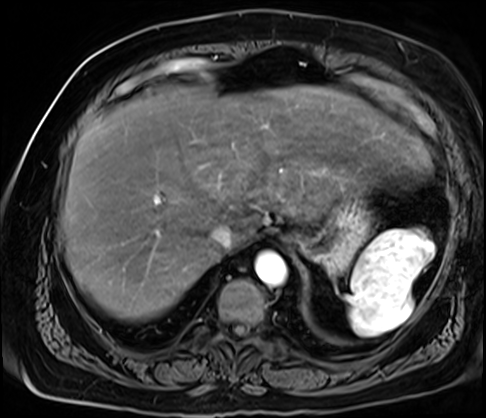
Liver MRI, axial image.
Arterial phase T1 with fat suppression.
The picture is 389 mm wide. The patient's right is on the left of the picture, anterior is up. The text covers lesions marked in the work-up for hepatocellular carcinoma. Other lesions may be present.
Impression: This patient had no HCC. No cirrhosis was recorded.
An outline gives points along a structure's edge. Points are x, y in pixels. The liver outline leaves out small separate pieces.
The outline of the liver runs through 297,88 314,89 353,99 381,111 417,140 425,150 434,171 431,184 417,191 403,194 385,192 335,199 318,213 300,219 282,219 274,215 263,214 260,216 261,219 255,233 238,246 232,247 230,227 227,224 218,224 208,231 207,236 225,251 205,267 171,305 158,315 146,320 120,320 105,306 91,299 85,293 73,277 68,264 66,250 67,222 64,213 79,137 113,112 148,96 172,92 197,92 219,97 236,97.